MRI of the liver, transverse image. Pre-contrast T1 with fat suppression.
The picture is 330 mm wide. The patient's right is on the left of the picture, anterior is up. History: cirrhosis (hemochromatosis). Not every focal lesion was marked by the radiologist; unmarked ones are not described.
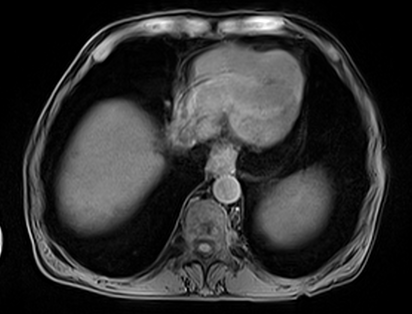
FINDINGS: There is a nodule of 12 mm in segment 7. It is darker than the liver on pre-contrast T1. This slice passes off its center.
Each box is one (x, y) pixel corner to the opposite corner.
The nodule lies within (71, 150) to (77, 156).